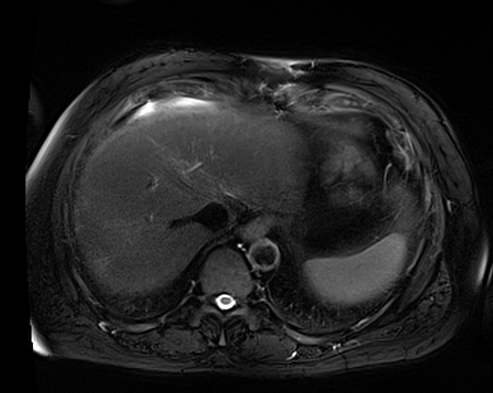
Liver MRI, axial image.
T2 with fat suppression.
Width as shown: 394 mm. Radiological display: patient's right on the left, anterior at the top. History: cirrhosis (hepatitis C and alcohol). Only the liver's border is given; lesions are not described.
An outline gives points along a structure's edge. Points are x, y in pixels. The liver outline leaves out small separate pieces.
Liver outline: 186,112 240,112 243,114 266,118 294,130 302,140 303,147 305,149 299,203 297,208 292,212 268,206 257,206 246,209 234,199 226,196 224,201 233,211 231,220 231,213 227,207 218,201 210,201 190,213 186,219 185,222 187,225 196,226 203,235 175,274 163,285 152,291 117,291 105,283 95,273 83,252 82,242 77,228 77,199 79,197 85,170 96,150 112,135 124,127 157,115 184,114.